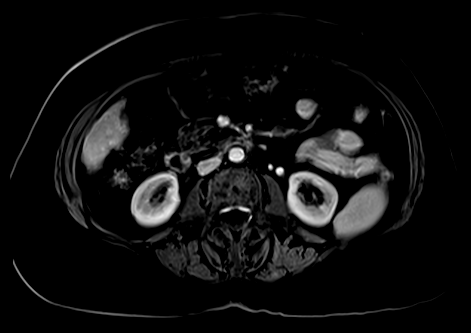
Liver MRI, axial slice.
Fat-suppressed T1, portal venous phase.
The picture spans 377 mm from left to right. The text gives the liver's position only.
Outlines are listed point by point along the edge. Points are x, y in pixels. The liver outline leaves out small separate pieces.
The liver's border passes through (121, 99) (124, 100) (119, 112) (119, 119) (121, 124) (126, 117) (128, 119) (129, 132) (120, 145) (112, 145) (108, 147) (101, 163) (92, 168) (83, 159) (84, 142) (96, 123) (108, 112) (112, 105).